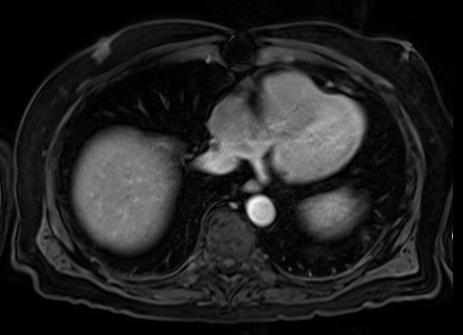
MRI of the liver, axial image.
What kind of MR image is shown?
Arterial phase T1 with fat suppression.
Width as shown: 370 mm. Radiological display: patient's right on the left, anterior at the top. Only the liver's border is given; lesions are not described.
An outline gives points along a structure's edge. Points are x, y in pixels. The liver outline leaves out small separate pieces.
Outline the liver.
The outline of the liver runs through 116,134 125,134 152,140 162,139 174,151 176,167 171,181 170,202 165,221 156,234 146,244 109,245 101,241 87,227 76,204 76,179 80,164 87,153 103,136.